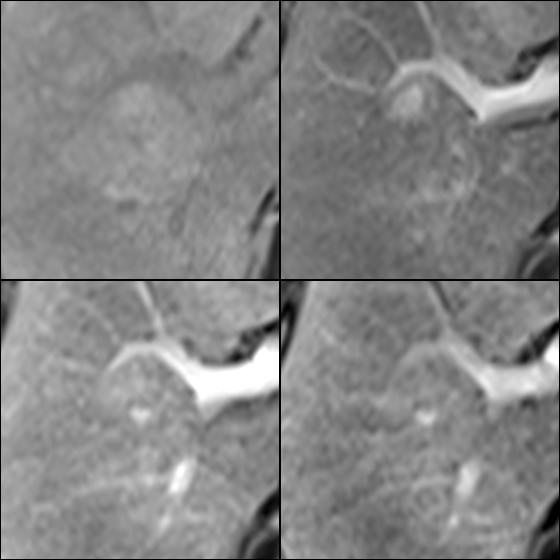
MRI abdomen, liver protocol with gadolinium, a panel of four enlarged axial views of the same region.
Top row, left to right: pre-contrast T1; arterial phase. Bottom row: portal venous phase; delayed phase.
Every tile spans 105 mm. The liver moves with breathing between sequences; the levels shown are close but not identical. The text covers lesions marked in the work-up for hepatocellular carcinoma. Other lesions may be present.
Findings: There is a 14 mm segment 5 lesion. It is brighter than the liver on pre-contrast T1. It is hyperenhancing in the arterial phase. It has nearly the same signal as the liver in the portal venous phase. It is about isointense to the liver in the delayed phase. The radiologist also recorded an enhancing capsule. Washout was recorded for this lesion and is subtle at most on these views.
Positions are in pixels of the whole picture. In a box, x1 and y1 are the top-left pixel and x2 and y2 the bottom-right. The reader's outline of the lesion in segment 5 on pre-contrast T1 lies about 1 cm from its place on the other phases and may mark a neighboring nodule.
On the portal venous phase tile, the lesion lies within x1=115 y1=368 x2=143 y2=398. On the arterial phase tile, the lesion lies within x1=392 y1=86 x2=422 y2=118.
IMPRESSION: Lesion of 14 mm in segment 5. Major LI-RADS features recorded: arterial phase hyperenhancement, washout and an enhancing capsule. LR-5 (definitely HCC). Diagnosed as hepatocellular carcinoma on imaging.